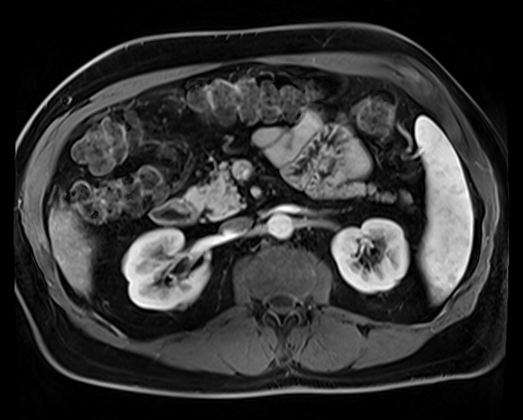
Liver MRI, transverse image.
Fat-suppressed T1, arterial phase.
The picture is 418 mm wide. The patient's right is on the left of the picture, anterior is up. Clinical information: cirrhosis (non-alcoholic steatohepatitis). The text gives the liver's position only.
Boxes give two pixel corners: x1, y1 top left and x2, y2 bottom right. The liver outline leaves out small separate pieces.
Bounding box of the liver: x1=54 y1=216 x2=85 y2=286.